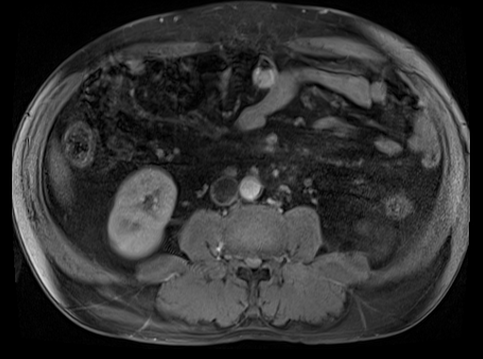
MRI of the liver, axial slice.
Arterial phase T1 with fat suppression.
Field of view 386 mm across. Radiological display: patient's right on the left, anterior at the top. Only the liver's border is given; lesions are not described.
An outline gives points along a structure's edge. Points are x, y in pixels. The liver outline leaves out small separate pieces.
The liver's border passes through 56,151 60,153 63,163 63,184 58,183 52,176 52,160.